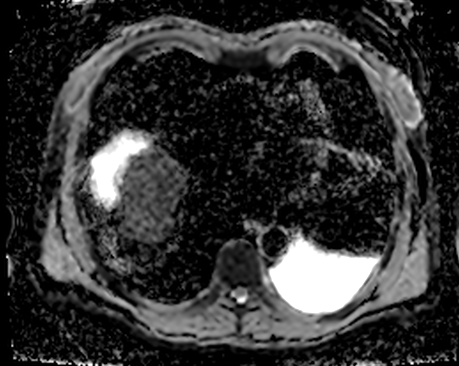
Hepatic MRI, ADC map, seven axial slices through the liver from superior to inferior.
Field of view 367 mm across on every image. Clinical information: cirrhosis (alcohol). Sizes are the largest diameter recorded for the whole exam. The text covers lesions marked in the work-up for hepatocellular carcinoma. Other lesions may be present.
Image 1 of 7
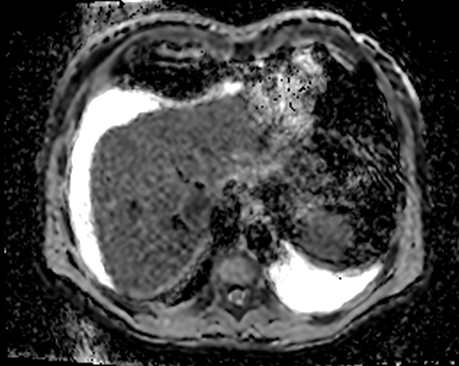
Image 2 of 7: A 28 mm observation in segment 8 has a lower ADC than the liver.
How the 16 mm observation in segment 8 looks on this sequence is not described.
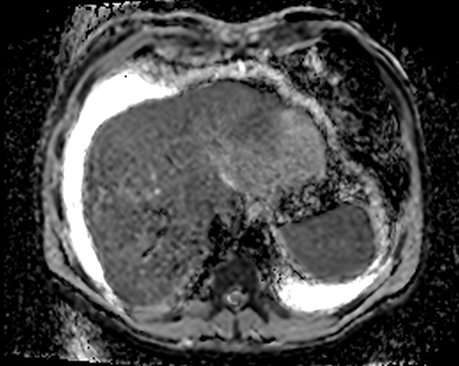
Image 3 of 7: The 28 mm observation in segment 8 is seen again.
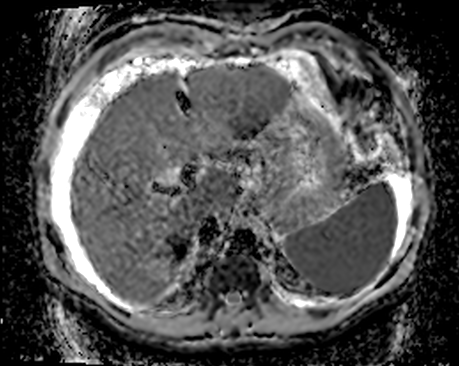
Image 4 of 7
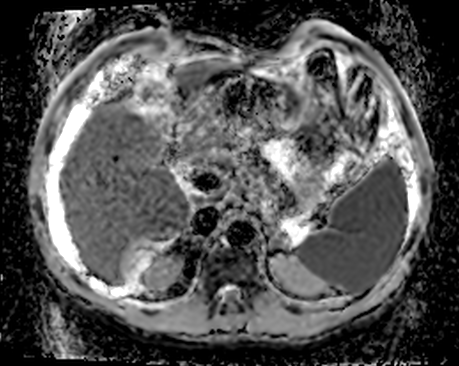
Image 5 of 7
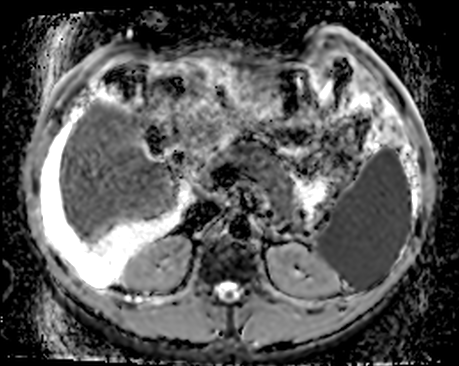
Image 6 of 7
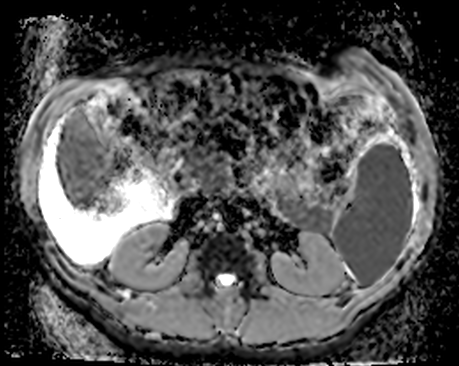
Image 7 of 7
- Findings: The 24 mm observation in segment 8 is not visible on the ADC map. The 18 mm observation in segment 5 has no correlate on the ADC map.
- Impression: Four lesions marked on this exam: observation of 24 mm in segment 8, LR-5, biopsy-proven HCC; 16 mm observation in segment 8, LR-5, HCC by imaging; 28 mm segment 8 observation, LR-5, biopsy-proven HCC; 18 mm segment 5 observation, LR-5, HCC by imaging. Multiple tumors, beyond early stage by the Barcelona criteria. The radiologist recorded moderate cirrhotic distortion, a nodular contour and varices as a sign of portal hypertension.